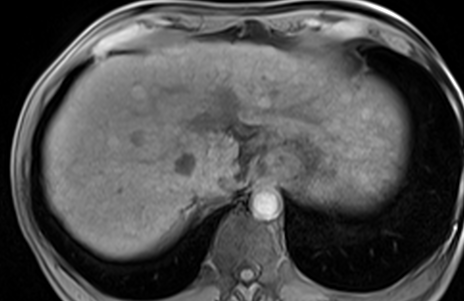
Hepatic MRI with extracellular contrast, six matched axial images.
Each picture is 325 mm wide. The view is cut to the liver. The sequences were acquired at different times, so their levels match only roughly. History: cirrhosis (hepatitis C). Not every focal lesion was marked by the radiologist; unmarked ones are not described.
(1/6) Fat-suppressed T1 before contrast. A 17 mm nodule in segment I is visible on pre-contrast T1.
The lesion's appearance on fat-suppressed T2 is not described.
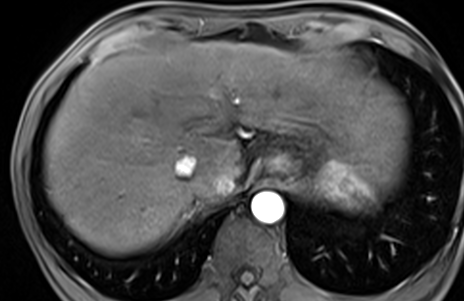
(2/6) Arterial phase T1 with fat suppression. The nodule in segment I shows arterial phase hyperenhancement.
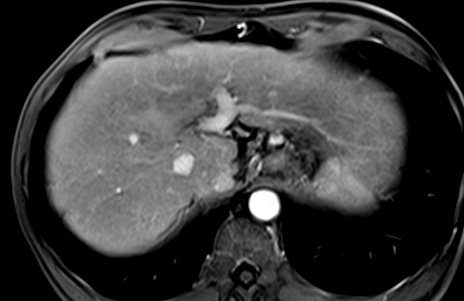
(3/6) Fat-suppressed T1, portal venous phase. The nodule in segment I stays brighter than the liver in the portal venous phase (no washout).
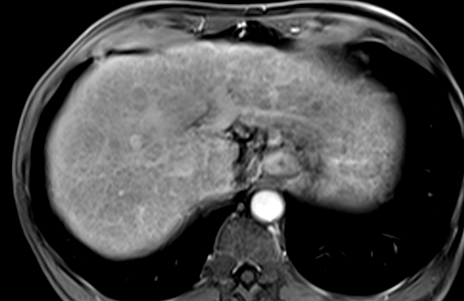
(4/6) Delayed phase T1 with fat suppression. The nodule in segment I is about isointense to the liver in the delayed phase.
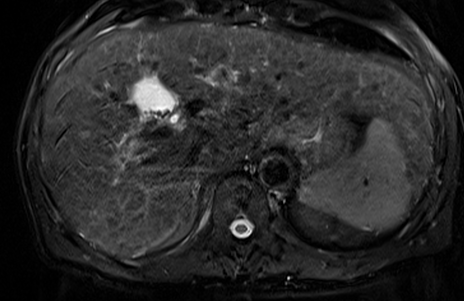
(5/6) T2 fat-sat.
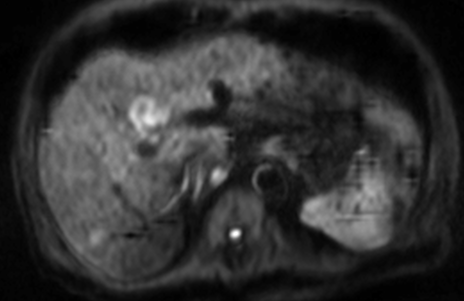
(6/6) DWI at high b-value (b = 600 s/mm²). The nodule in segment I has high signal on high b-value diffusion.
Findings: An enhancing capsule in the delayed phase was recorded for this lesion. Washout in the delayed phase was recorded for this lesion and is subtle at most on these images.
Conclusion: Nodule of 17 mm in segment I. LR-5 (definitely HCC). HCC by imaging criteria. Also in view: a 15 mm nodule in segment VII (LR-5, HCC by imaging).